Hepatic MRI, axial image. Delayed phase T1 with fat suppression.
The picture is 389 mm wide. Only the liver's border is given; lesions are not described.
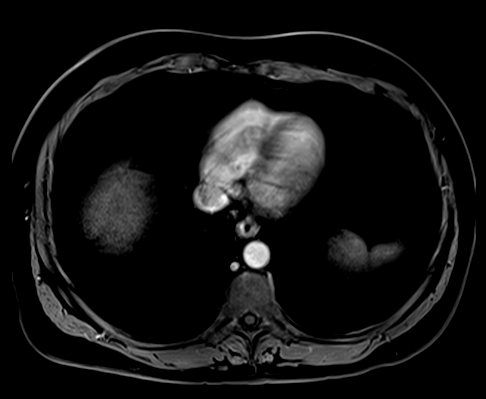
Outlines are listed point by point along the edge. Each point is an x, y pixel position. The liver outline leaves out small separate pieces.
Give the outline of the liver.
Liver outline: 126,153 138,154 145,157 150,162 156,163 165,172 166,181 165,196 154,226 135,253 121,259 103,251 93,241 84,226 84,196 86,194 87,186 111,163.